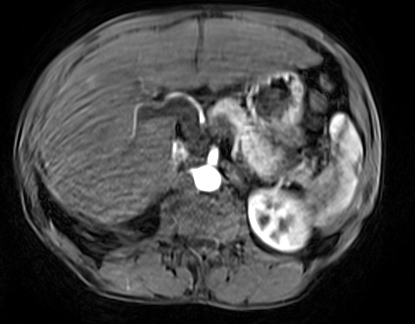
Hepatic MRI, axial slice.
Arterial phase T1 with fat suppression.
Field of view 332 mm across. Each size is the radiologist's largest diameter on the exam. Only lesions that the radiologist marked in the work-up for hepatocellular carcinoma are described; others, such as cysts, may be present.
FINDINGS: A nodule of 22 mm in segment 5 is seen. It shows arterial phase hyperenhancement. It is cut away from its widest part here.
Summary: With all sequences, the radiologist's category is LI-RADS category LR-5 (definitely HCC). Tissue diagnosis: poorly differentiated HCC.